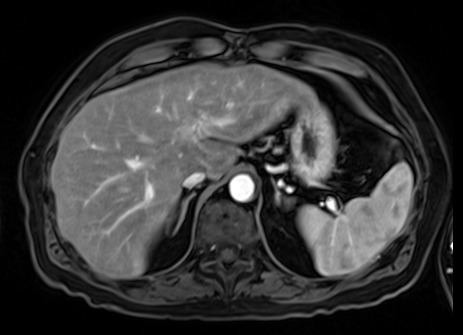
Hepatic MRI, axial image.
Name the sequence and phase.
T1 fat-sat after contrast, arterial phase.
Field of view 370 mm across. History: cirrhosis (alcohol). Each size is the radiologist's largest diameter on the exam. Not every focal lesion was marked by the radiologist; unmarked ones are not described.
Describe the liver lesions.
There is an observation in segments II and IV. It shows arterial phase hyperenhancement. It is cut away from its widest part here.
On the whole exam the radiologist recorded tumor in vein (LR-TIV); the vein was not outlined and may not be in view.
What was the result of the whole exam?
Tissue diagnosis: well differentiated HCC.